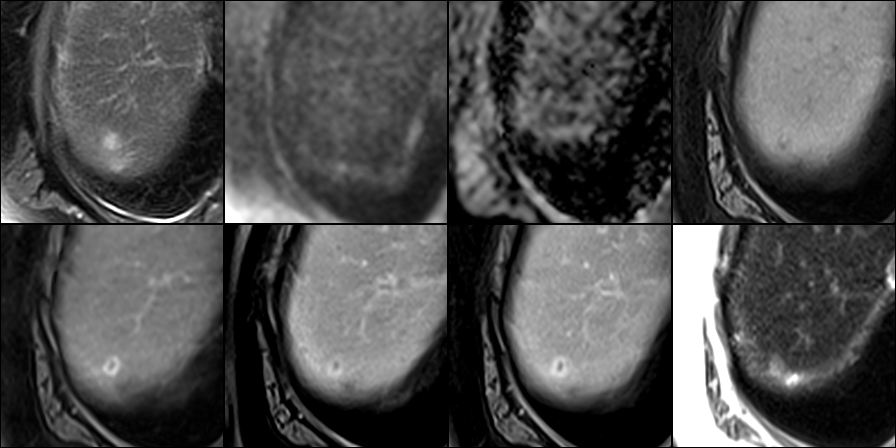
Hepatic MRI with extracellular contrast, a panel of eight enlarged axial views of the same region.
Top row, left to right: fat-suppressed T2; high-b DWI; ADC map; pre-contrast T1. Bottom row: arterial phase; portal venous phase; delayed phase; T2 HASTE.
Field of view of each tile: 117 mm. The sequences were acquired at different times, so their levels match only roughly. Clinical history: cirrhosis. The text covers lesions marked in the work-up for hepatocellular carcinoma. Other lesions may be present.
A lesion of 1.2 cm in segment 7 is seen. It has high signal on T2. It is darker than the liver on pre-contrast T1. It shows arterial phase hyperenhancement. It shows no washout in the portal venous phase and is bordered by an enhancing capsule. It remains hyperintense to the liver in the delayed phase without washout. It has no correlate on high b-value diffusion or on the ADC map. No restricted diffusion is seen.
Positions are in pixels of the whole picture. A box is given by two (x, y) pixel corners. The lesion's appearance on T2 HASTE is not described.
On the portal venous phase tile, the lesion lies within (329, 358)-(342, 375). LI-RADS category LR-4 (probably HCC). Recorded as a presumed dysplastic nodule; not diagnosed as HCC.